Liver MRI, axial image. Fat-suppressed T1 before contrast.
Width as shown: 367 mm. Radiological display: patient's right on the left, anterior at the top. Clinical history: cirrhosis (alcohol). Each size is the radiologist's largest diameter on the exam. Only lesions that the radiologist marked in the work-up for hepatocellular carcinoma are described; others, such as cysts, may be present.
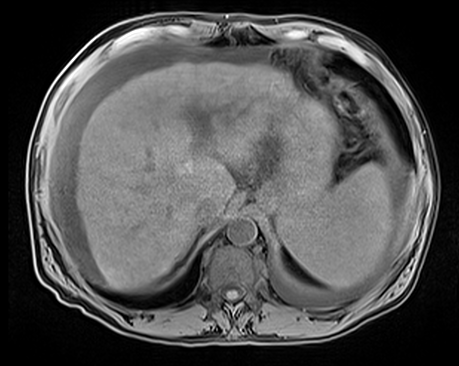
- Findings: There is a 2.4 cm segment 8 lesion. It is brighter than the liver on pre-contrast T1. It is cut away from its widest part here.
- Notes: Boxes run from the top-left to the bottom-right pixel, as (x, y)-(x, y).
- Position: The lesion lies within (176, 163)-(193, 174).